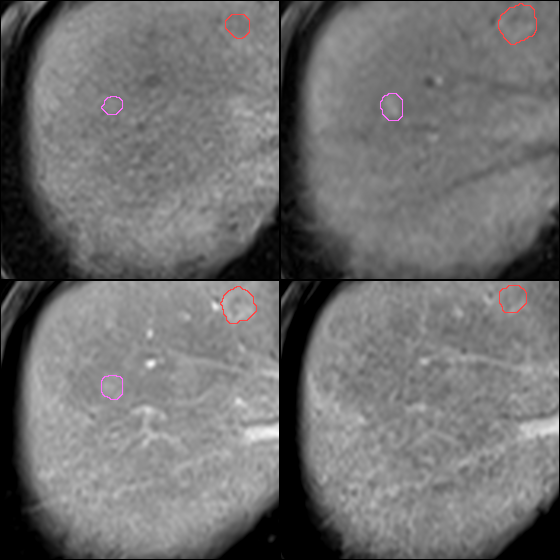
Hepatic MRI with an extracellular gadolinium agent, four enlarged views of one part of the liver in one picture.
Top row, left to right: pre-contrast T1; arterial phase. Bottom row: portal venous phase; delayed phase.
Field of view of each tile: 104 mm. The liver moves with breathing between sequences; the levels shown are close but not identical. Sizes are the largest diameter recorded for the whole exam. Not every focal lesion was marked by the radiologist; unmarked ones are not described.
Findings: A lesion of 9 mm in segment VIII is seen. It is slightly brighter than the liver on pre-contrast T1. It is brighter than the liver in the arterial phase. It does not wash out in the portal venous phase and shows no capsule. It is not visible in the delayed phase.
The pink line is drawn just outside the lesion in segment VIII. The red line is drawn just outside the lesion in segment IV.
Conclusion: 9 mm segment VIII lesion. Major features: arterial phase hyperenhancement. LI-RADS LR-3. The radiologist's working diagnosis was a dysplastic nodule. Also in view: a 1.2 cm lesion in segment IV (LR-5, HCC by imaging).